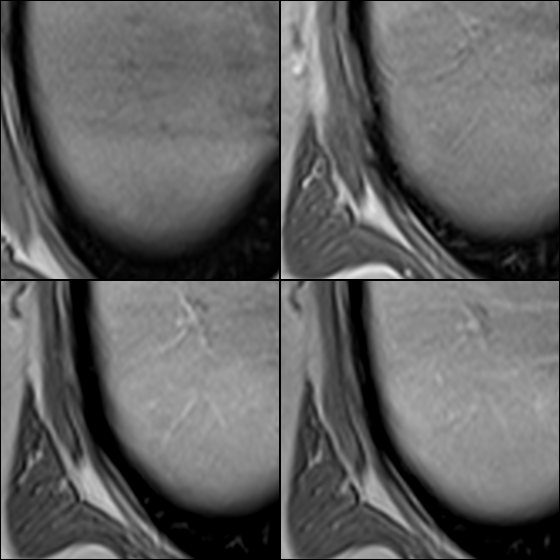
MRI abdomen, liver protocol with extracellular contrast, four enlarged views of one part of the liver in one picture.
Tiles from left to right. Upper row: pre-contrast T1; arterial phase. Lower row: portal venous phase; delayed phase.
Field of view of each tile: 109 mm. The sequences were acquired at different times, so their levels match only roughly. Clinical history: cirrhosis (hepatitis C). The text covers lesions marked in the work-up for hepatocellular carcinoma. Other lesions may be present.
IMPRESSION: No HCC was found on this exam.